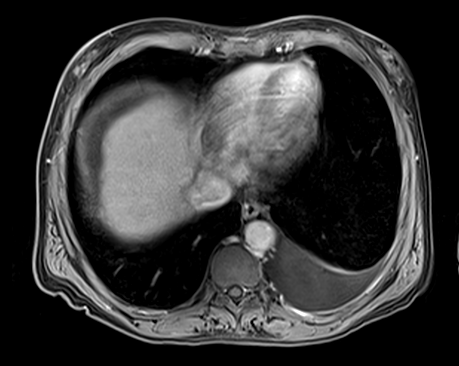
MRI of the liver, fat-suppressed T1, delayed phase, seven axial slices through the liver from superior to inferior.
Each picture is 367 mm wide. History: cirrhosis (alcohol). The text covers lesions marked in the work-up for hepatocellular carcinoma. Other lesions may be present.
Image 1: A nodule of 16 mm in segment VIII has nearly the same signal as the liver in the delayed phase and has an enhancing capsule.
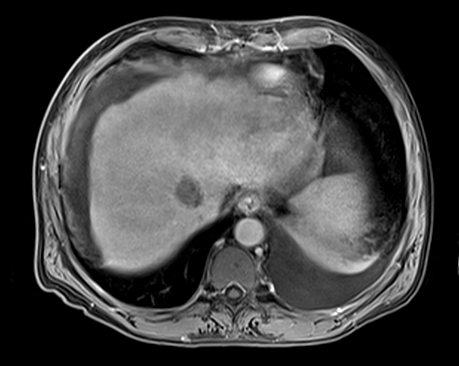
Image 2: A 28 mm segment VIII nodule is darker than the liver in the delayed phase.
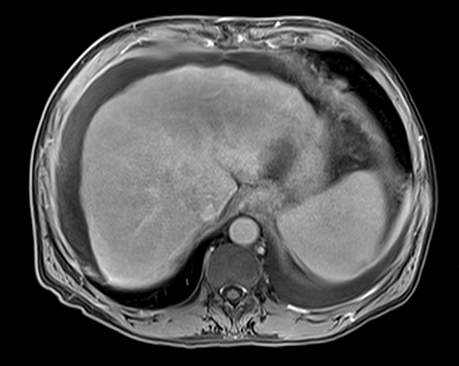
Image 3: A 24 mm nodule in segment VIII is partly darker than the liver in the delayed phase (subtle washout).
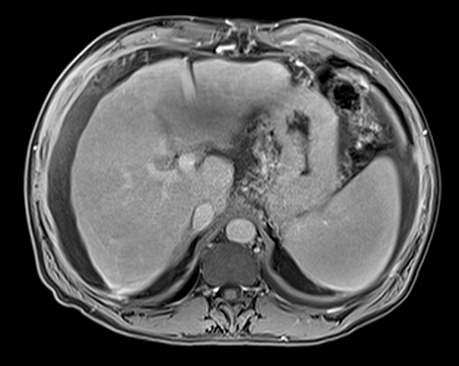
Image 4
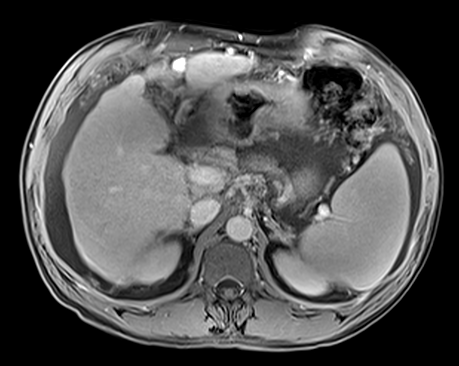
Image 5
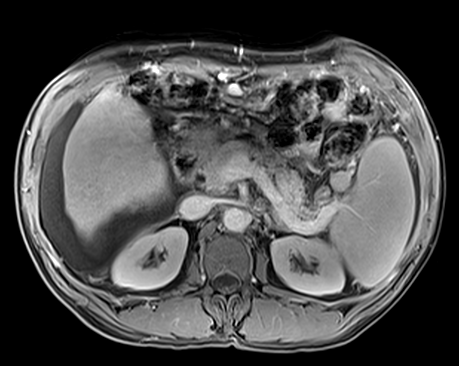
Image 6: An 18 mm segment V nodule shows washout in the delayed phase.
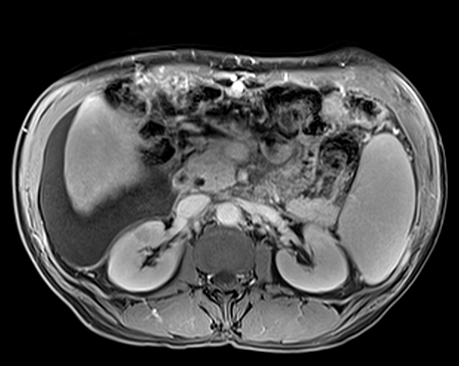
Image 7
Marked on the whole exam (four): 28 mm segment VIII nodule, LR-5, biopsy-proven HCC; nodule of 24 mm in segment VIII, LR-5, biopsy-proven HCC; nodule of 18 mm in segment V, LR-5, HCC by imaging; nodule of 16 mm in segment VIII, LR-5, HCC by imaging. Multiple tumors, beyond early stage by the Barcelona criteria. The radiologist recorded moderate cirrhotic distortion, a nodular contour and varices as a sign of portal hypertension.